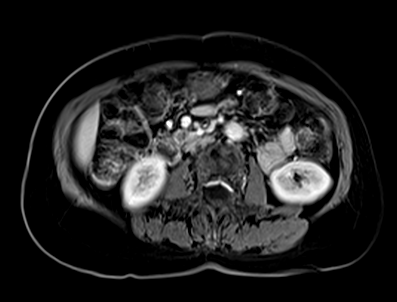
Liver MRI, axial slice.
T1 fat-sat after contrast, portal venous phase.
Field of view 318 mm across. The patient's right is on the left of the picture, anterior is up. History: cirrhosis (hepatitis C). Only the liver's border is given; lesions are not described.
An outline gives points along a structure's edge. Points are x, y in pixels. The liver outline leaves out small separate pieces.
Liver outline: (98, 101) (94, 148) (92, 150) (92, 156) (85, 169) (81, 169) (74, 159) (72, 134) (74, 132) (75, 123) (83, 112).